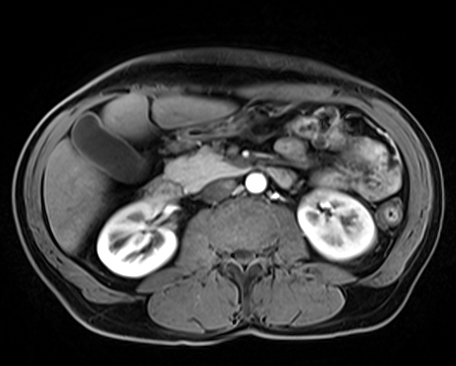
MRI of the liver, transverse image.
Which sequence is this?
Fat-suppressed T1, arterial phase.
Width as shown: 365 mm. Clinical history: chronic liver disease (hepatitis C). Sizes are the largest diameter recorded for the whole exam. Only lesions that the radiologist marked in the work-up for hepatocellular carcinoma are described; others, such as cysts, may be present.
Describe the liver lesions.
No HCC was found on this exam.
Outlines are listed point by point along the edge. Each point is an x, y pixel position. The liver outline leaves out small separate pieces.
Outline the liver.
Liver outline: 65,138 68,140 72,150 77,156 109,178 105,199 101,208 99,209 94,222 87,230 84,240 74,251 70,251 65,248 55,236 47,211 45,196 46,174 51,155. Another part of it: 161,96 185,96 219,100 231,105 237,105 237,107 227,114 165,127 159,124 153,112 154,104. A separate part of the liver in this plane: 140,94 145,95 147,98 148,109 146,116 148,122 155,127 153,131 146,133 139,139 135,139 104,123 104,112 106,107 112,101 124,96.